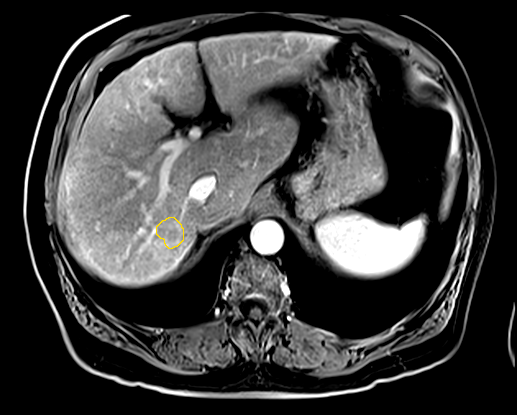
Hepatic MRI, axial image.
Fat-suppressed T1, delayed phase.
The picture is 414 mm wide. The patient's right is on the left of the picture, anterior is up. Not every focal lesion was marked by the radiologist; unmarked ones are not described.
There is a 28 mm segment 7 lesion. It shows subtle washout in the delayed phase.
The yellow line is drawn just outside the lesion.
On the whole exam it was read as LR-5, definitely HCC. Biopsy showed well differentiated hepatocellular carcinoma.